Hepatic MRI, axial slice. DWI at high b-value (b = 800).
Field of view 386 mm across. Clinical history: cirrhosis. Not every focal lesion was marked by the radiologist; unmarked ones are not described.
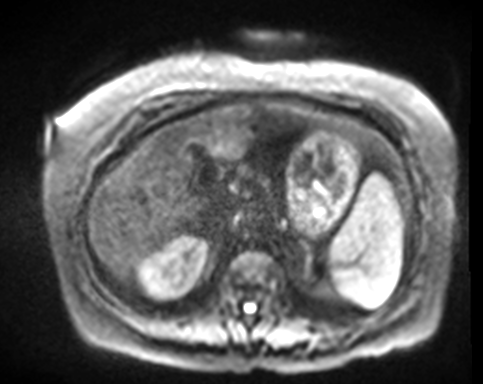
This image shows a 4.4 cm segment IV lesion. It is slightly brighter than the liver on high b-value diffusion.